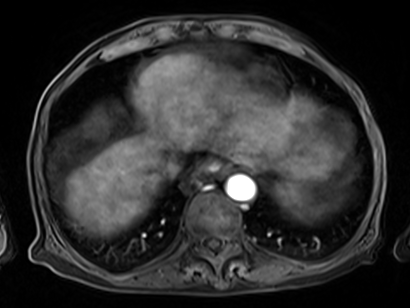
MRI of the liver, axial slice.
Fat-suppressed T1, arterial phase.
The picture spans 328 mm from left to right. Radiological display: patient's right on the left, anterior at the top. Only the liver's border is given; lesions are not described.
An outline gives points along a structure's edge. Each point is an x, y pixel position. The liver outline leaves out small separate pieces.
The liver's border passes through (178, 56) (197, 58) (214, 70) (239, 77) (257, 86) (279, 103) (294, 105) (299, 108) (311, 120) (319, 133) (332, 148) (336, 161) (331, 171) (326, 175) (310, 176) (290, 173) (280, 168) (256, 168) (246, 162) (241, 162) (233, 158) (229, 154) (207, 146) (196, 148) (174, 148) (170, 151) (166, 151) (160, 159) (160, 163) (148, 184) (147, 202) (141, 210) (114, 229) (106, 231) (94, 230) (85, 222) (77, 208) (77, 193) (80, 178) (85, 170) (96, 159) (114, 147) (129, 140) (140, 139) (148, 136) (148, 123) (138, 100) (138, 89) (141, 80) (145, 73) (158, 63) (168, 58).